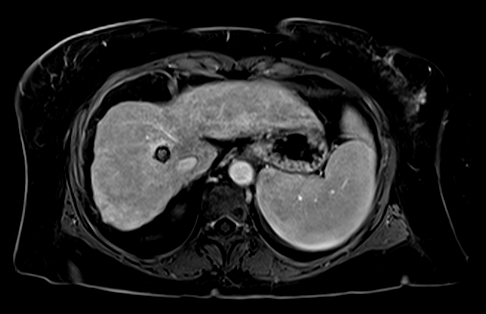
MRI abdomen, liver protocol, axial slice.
T1 fat-sat after contrast, delayed phase.
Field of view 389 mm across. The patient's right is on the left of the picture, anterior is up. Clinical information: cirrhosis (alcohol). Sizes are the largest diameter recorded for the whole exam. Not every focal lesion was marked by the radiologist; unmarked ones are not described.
A 1.1 cm lesion in segment 8 is seen. It does not wash out in the delayed phase and has no enhancing capsule. With all sequences, the radiologist's category is LR-3, intermediate probability of malignancy. The radiologist's working diagnosis was a dysplastic nodule.